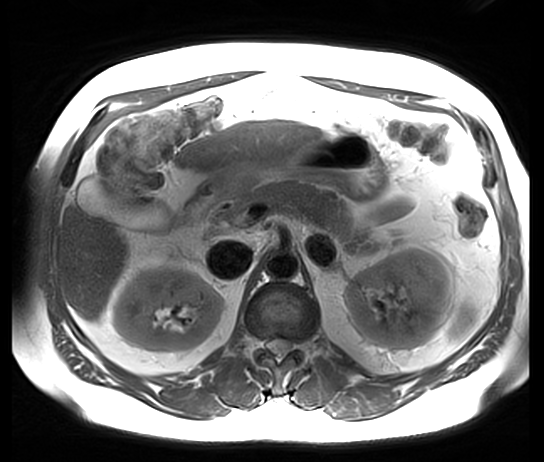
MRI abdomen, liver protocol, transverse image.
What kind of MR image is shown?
T2, fat suppression incomplete.
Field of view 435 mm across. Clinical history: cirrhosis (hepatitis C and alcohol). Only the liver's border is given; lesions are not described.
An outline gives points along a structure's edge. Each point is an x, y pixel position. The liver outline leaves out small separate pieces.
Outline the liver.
The outline of the liver runs through 69,204 73,204 85,214 99,215 117,224 118,230 125,241 122,266 120,268 117,281 100,311 100,318 94,322 84,318 66,300 61,277 59,275 59,237 61,235 62,219 69,207. A separate part of the liver in this plane: 256,116 261,116 263,118 279,118 281,116 301,118 321,134 308,142 294,145 279,154 272,156 233,157 205,171 194,164 182,164 175,159 182,148 189,143 227,128 244,118 254,118.